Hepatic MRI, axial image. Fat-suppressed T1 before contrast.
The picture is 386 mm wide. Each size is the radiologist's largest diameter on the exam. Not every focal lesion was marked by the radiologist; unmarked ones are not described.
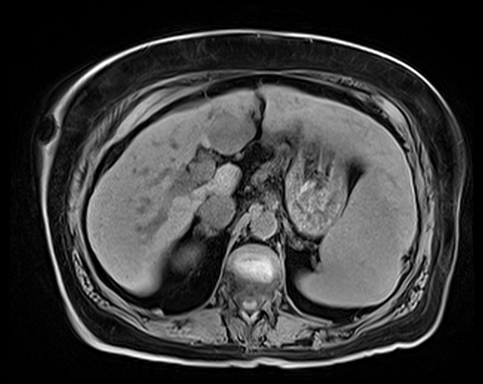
{"findings": "There is a 44 mm lesion in segment IV. It is darker than the liver on pre-contrast T1.",
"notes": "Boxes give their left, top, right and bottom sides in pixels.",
"position": "Bounding box of the lesion: left=209, top=114, right=254, bottom=155.", "impression": "Reading of the full exam: LR-5, definitely HCC. HCC by imaging criteria."}